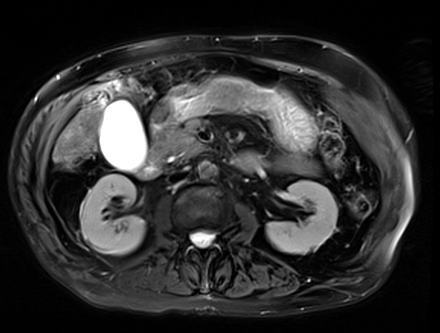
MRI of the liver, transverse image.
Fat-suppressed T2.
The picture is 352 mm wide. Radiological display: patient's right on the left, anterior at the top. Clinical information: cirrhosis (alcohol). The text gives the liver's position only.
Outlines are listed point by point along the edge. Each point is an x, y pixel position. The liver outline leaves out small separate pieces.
The outline of the liver runs through 86,109 100,109 100,120 98,122 97,132 91,144 71,158 54,159 55,146 61,134 66,127 69,126 75,116. Another part of it: 223,80 235,81 261,92 271,92 273,95 270,97 253,97 237,103 234,106 226,106 224,108 215,106 211,102 209,94 212,86 217,81.